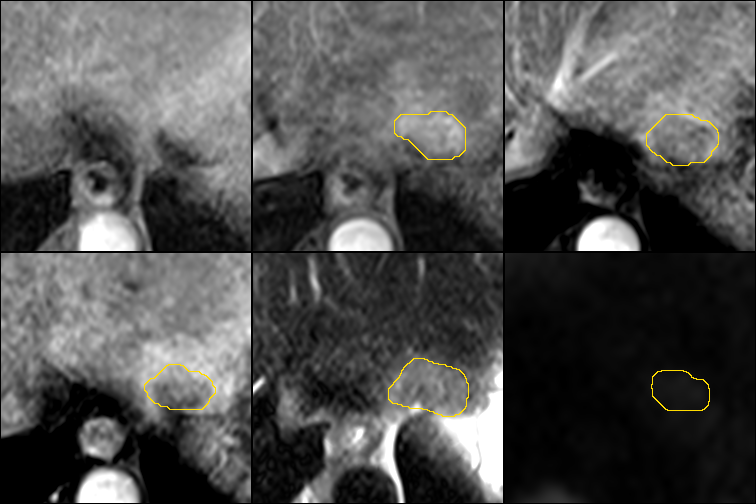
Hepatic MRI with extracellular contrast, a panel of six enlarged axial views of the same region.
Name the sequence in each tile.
Tiles from left to right. Upper row: pre-contrast T1; arterial phase; portal venous phase. Lower row: delayed phase; fat-suppressed T2; high-b DWI.
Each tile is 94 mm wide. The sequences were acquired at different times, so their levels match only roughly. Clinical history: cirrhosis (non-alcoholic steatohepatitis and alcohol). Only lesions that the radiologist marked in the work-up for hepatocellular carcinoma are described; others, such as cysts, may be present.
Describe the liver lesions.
There is a 28 mm segment 2 lesion. It is hyperenhancing in the arterial phase. It washes out in the portal venous phase. It washes out in the delayed phase and has an enhancing capsule. It is brighter than the liver on T2. It is much brighter than the liver on high b-value diffusion. It cannot be told from the liver on pre-contrast T1.
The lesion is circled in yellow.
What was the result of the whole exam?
28 mm lesion in segment 2. LI-RADS LR-5. Diagnosed as hepatocellular carcinoma on imaging.